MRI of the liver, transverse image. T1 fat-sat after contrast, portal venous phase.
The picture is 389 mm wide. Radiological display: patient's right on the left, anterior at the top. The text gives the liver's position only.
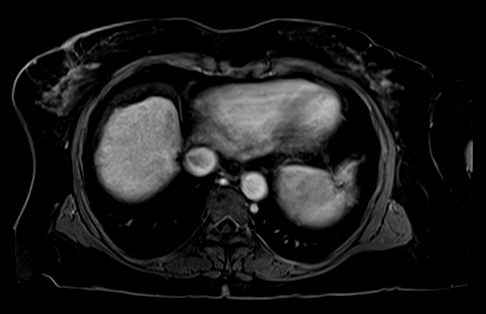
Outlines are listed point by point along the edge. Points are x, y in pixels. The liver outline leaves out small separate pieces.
The liver's border passes through (152, 98) (166, 99) (175, 108) (181, 139) (181, 150) (175, 153) (172, 157) (172, 164) (176, 171) (161, 189) (150, 196) (141, 199) (123, 199) (111, 193) (102, 183) (102, 179) (98, 171) (96, 151) (99, 147) (99, 142) (102, 138) (103, 132) (109, 122) (123, 108) (143, 104).